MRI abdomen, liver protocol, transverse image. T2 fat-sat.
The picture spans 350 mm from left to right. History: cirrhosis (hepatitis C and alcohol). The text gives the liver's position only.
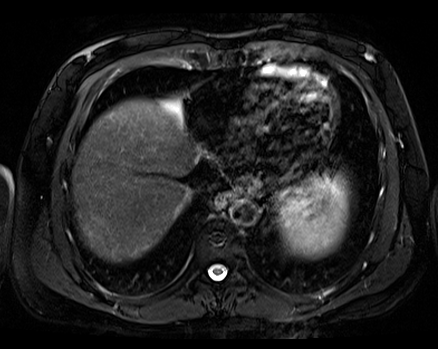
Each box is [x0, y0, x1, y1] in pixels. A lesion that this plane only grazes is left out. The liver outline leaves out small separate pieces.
The liver lies within [76, 104, 195, 254].